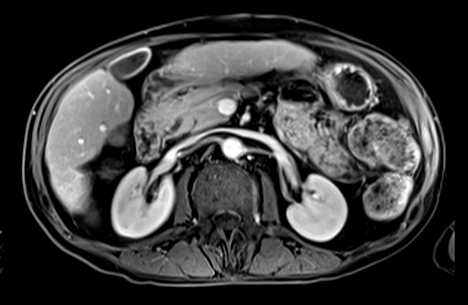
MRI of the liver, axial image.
Fat-suppressed T1, delayed phase.
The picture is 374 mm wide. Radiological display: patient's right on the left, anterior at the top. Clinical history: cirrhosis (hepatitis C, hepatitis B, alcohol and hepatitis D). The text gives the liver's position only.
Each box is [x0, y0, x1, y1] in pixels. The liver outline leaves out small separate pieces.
The liver lies within [44, 70, 131, 206]. Another part of it: [164, 41, 315, 82].